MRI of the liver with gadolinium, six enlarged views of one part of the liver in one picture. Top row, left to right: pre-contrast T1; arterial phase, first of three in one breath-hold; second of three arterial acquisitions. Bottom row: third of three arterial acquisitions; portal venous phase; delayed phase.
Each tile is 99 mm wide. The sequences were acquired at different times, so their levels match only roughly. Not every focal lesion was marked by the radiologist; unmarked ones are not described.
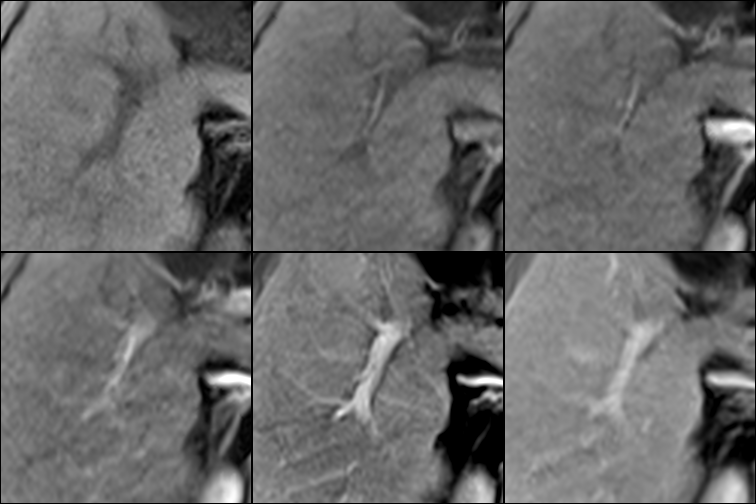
No HCC was found on this exam. Known cirrhosis.